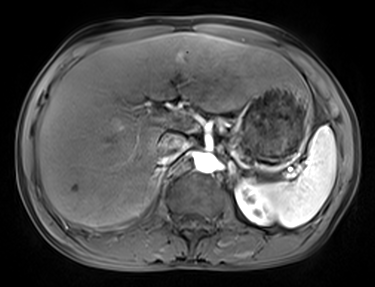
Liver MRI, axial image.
Arterial phase T1 with fat suppression.
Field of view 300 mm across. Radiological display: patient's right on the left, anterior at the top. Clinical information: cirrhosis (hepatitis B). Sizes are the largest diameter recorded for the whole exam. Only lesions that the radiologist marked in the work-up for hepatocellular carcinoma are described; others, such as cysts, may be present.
Lesion of 14 mm in segment 5. It is hyperenhancing in the arterial phase. This image shows a lesion of 12 mm in segment 2. It is hyperenhancing in the arterial phase.
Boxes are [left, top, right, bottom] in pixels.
Bounding box of the lesion in segment 5: [113, 118, 123, 131]. Position of the lesion in segment 2: [176, 51, 186, 62]. Whole exam. The lesion in segment 5: LR-5, HCC by imaging. The lesion in segment 2: LR-5, HCC by imaging.